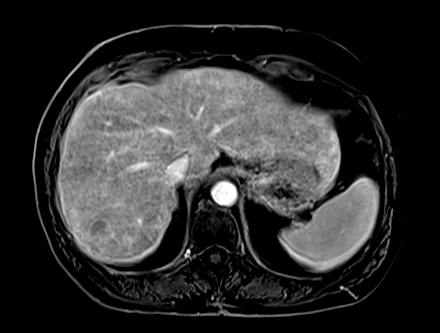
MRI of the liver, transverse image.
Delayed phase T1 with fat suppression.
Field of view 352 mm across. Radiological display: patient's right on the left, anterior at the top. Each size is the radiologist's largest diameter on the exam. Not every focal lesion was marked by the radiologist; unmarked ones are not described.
There is a 30 mm segment VII lesion. It is darker than the liver in the delayed phase (washout). It is cut away from its widest part here. An enhancing capsule in the delayed phase was recorded for this lesion.
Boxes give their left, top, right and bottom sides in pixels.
Position of the lesion: left=90, top=221, right=111, bottom=245. Reading of the full exam: LI-RADS LR-5. Diagnosed as hepatocellular carcinoma on imaging.